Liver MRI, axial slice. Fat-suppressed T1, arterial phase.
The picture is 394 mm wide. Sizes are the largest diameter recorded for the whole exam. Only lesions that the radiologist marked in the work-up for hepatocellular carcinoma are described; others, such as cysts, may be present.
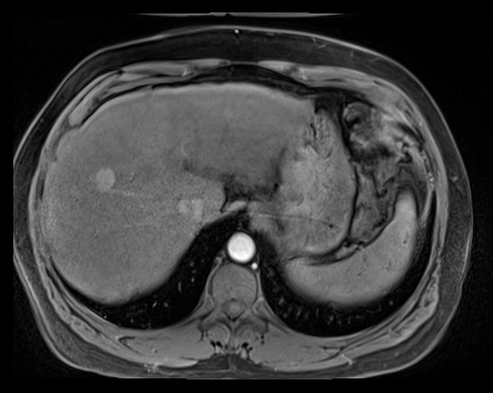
Lesion in segment 8. It enhances more than the liver in the arterial phase.
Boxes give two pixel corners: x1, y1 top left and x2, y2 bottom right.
Position of the lesion: x1=87 y1=169 x2=114 y2=192. Reading of the full exam: LR-5, definitely HCC. Diagnosed as hepatocellular carcinoma on imaging.